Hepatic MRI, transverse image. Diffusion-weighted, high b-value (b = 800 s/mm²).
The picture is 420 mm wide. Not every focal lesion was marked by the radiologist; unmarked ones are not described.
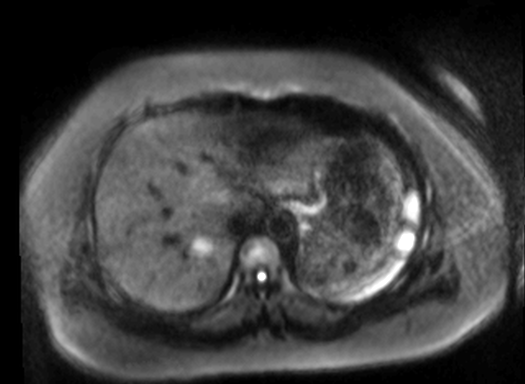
21 mm segment 7 observation. It is hyperintense on high b-value diffusion. On the whole exam it was read as LR-5, definitely HCC. Biopsy: well differentiated hepatocellular carcinoma.